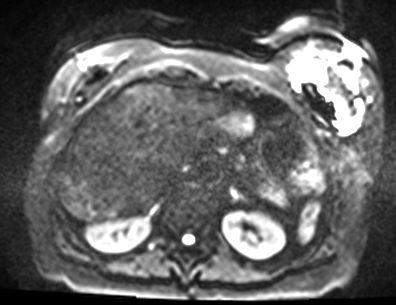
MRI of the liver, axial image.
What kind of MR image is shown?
DWI at high b-value, b800.
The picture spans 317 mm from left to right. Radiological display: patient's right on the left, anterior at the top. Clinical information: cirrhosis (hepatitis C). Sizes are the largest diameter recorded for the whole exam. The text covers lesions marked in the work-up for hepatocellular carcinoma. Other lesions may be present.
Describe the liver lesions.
A lesion of 3.2 cm in the liver is seen. It is brighter than the liver on high b-value diffusion.
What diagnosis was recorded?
On the whole exam it was read as LR-5 (definitely HCC). Biopsy: moderately differentiated hepatocellular carcinoma.